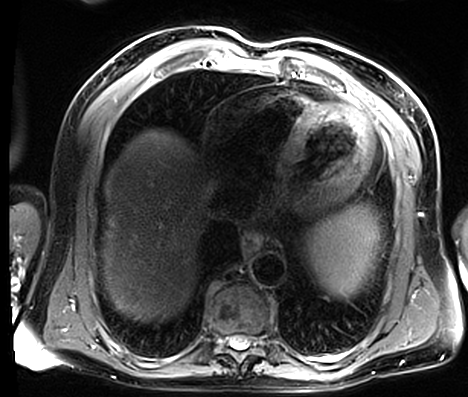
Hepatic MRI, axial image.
Fat-suppressed T2.
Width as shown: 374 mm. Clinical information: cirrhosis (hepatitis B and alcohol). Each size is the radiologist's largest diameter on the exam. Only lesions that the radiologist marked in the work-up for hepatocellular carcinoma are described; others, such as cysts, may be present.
Conclusion: This patient had no HCC.